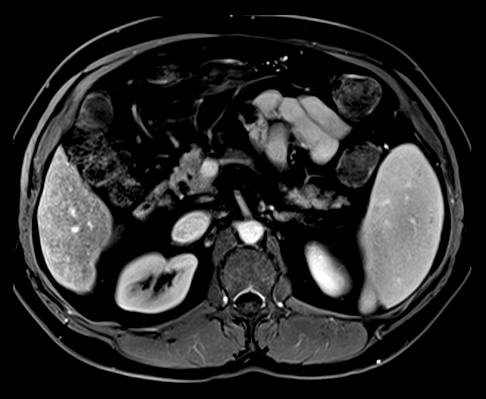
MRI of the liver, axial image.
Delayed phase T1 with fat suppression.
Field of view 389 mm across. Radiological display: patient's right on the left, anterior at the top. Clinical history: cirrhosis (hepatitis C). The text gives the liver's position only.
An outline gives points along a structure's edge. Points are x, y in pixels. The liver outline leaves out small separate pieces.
The liver's border passes through 58,147 62,160 70,168 82,186 92,193 110,214 110,221 108,223 104,239 101,241 101,247 95,258 95,273 92,278 92,284 84,290 73,290 70,287 53,282 35,243 34,232 32,230 32,220 34,218 35,208 38,205 41,189.